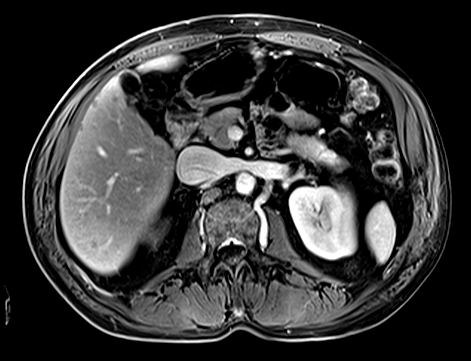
Liver MRI, axial slice.
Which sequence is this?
Delayed phase T1 with fat suppression.
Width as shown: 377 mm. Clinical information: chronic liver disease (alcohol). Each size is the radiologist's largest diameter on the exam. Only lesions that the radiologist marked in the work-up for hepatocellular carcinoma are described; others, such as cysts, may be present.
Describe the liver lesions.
No hepatocellular carcinoma was diagnosed in this patient.